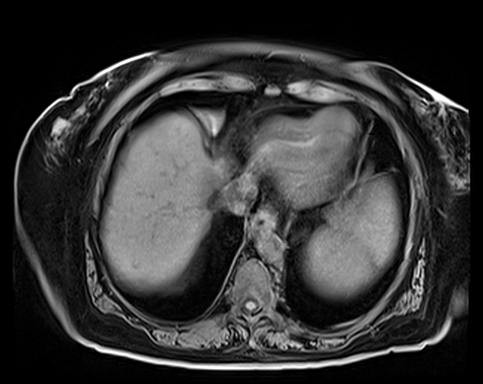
MRI of the liver, transverse image.
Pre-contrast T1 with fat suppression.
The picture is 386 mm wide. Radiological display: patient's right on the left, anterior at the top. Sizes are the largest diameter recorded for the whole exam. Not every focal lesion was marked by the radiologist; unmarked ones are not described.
Reading: A 12 mm nodule in segment 7 is seen. It is about isointense to the liver on pre-contrast T1. This slice passes off its center.
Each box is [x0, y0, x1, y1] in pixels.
Bounding box of the nodule: [133, 260, 138, 267].